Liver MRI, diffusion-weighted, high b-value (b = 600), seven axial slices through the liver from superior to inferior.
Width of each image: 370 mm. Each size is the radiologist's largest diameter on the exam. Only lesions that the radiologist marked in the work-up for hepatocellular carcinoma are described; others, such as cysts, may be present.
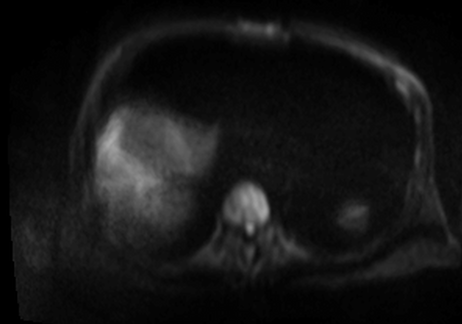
Image 1 of 7
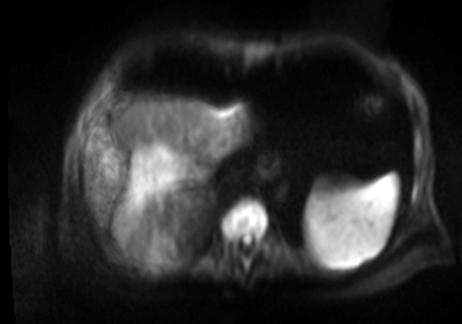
Image 2 of 7
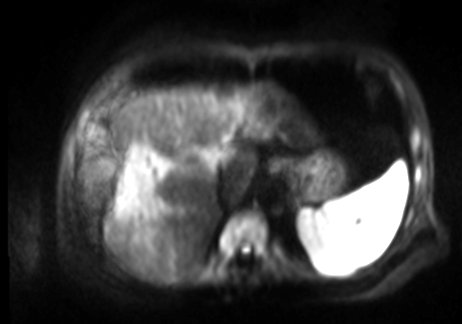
Image 3 of 7
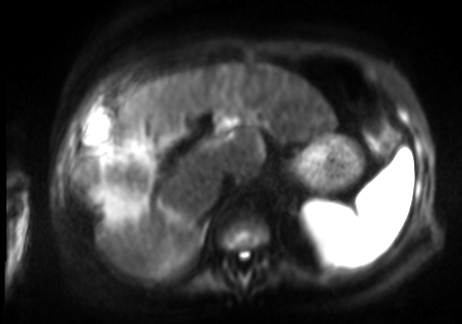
Image 4 of 7
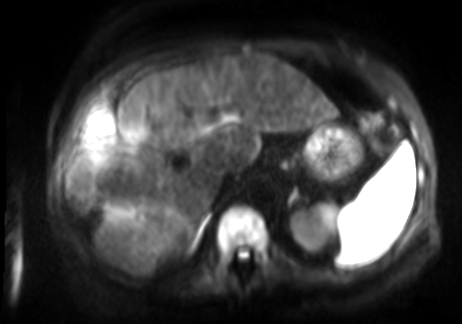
Image 5 of 7
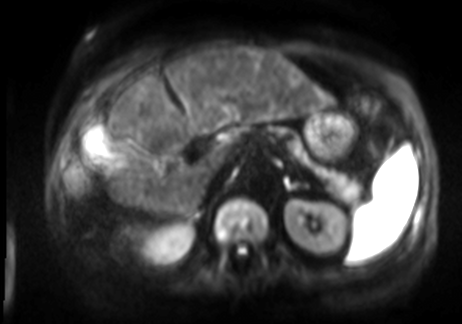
Image 6 of 7
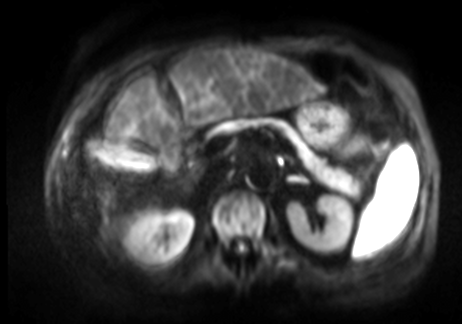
Image 7 of 7
Summary: This patient had no HCC. Known cirrhosis.